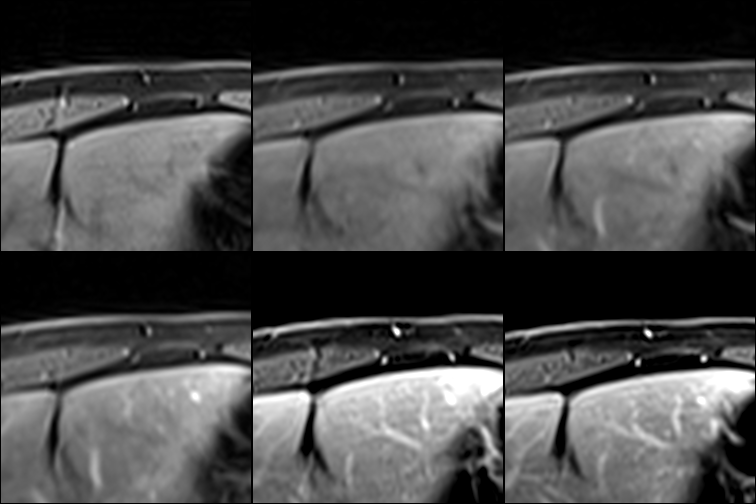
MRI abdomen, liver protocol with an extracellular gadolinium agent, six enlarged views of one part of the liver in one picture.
Tiles from left to right. Upper row: pre-contrast T1; first of three arterial acquisitions; arterial phase, second of three in one breath-hold. Lower row: third of three arterial acquisitions; portal venous phase; delayed phase.
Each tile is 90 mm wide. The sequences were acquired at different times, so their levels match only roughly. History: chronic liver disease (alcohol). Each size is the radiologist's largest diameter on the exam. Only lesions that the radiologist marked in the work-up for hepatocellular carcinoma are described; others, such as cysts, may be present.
Impression: This patient had no HCC.